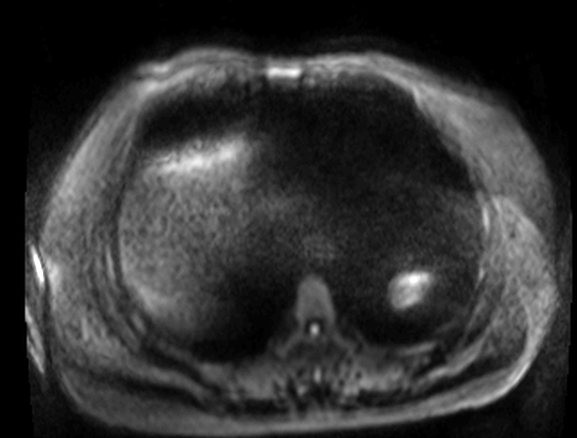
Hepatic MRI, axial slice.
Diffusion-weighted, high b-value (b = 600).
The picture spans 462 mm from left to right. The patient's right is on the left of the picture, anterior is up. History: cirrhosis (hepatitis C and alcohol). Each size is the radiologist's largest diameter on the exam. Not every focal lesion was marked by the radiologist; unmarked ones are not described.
Conclusion: No HCC was found on this exam.